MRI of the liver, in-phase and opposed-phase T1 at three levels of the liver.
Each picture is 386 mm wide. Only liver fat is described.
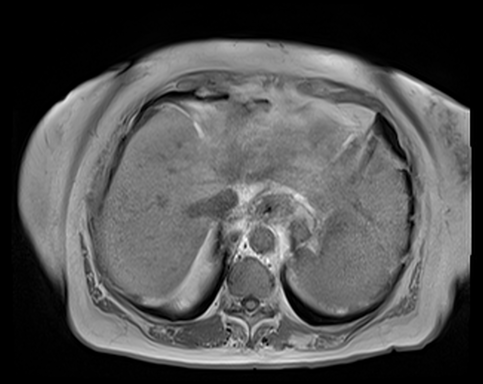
1. T1 in-phase.
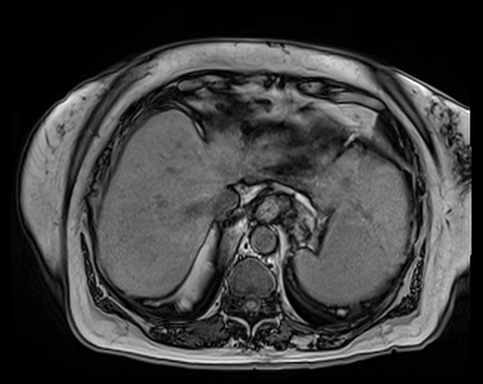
2. Opposed-phase T1.
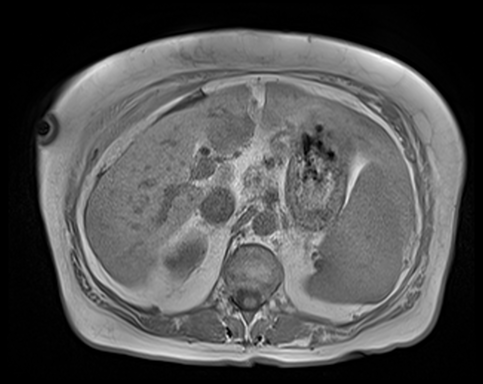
3. In-phase T1.
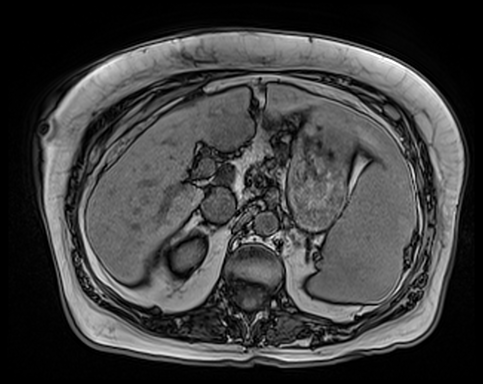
4. Opposed-phase T1.
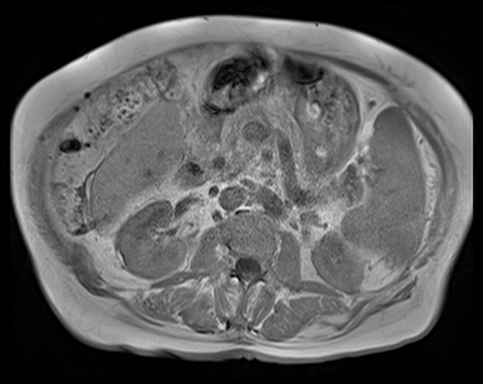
5. T1 in-phase.
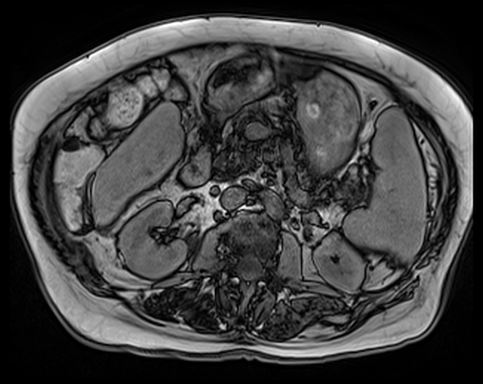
6. T1 out-of-phase.
{"findings": "There is no clear signal loss from in-phase to opposed-phase.", "impression": "No steatosis."}